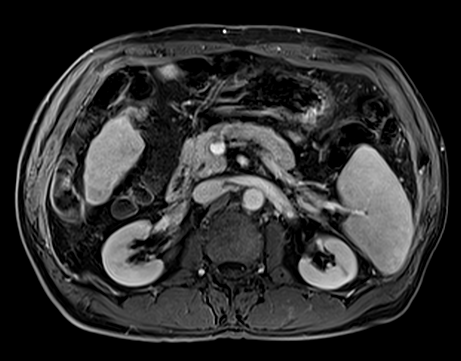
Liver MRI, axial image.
Delayed phase T1 with fat suppression.
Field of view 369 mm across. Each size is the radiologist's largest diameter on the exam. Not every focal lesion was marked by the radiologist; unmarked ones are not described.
Findings: A 23 mm segment VI observation is seen. It is darker than the liver in the delayed phase (washout). An enhancing capsule in the delayed phase was recorded for this lesion.
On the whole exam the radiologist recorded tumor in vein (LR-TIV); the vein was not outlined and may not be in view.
Summary: Recorded as hepatocellular carcinoma.